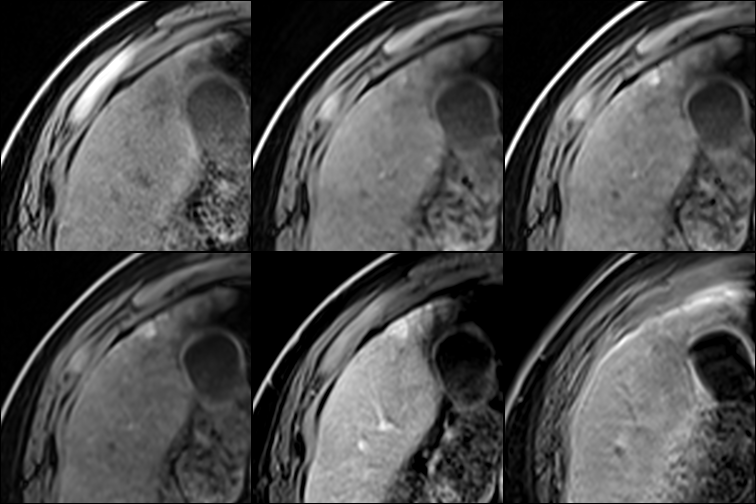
MRI abdomen, liver protocol with extracellular contrast, a panel of six enlarged axial views of the same region.
Top row, left to right: pre-contrast T1; first of three arterial acquisitions; second of three arterial acquisitions. Bottom row: arterial phase, third of three in one breath-hold; portal venous phase; delayed phase.
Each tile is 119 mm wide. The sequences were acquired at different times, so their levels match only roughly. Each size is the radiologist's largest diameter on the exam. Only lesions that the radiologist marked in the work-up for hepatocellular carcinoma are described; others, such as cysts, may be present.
Findings: A nodule of 12 mm in segment V is seen. It is hyperenhancing in the arterial phase. It is brighter than the liver in the portal venous phase and shows no capsule. It is about isointense to the liver in the delayed phase. It is not visible on pre-contrast T1. Washout in the portal venous phase was recorded for this lesion but is not obvious on these views.
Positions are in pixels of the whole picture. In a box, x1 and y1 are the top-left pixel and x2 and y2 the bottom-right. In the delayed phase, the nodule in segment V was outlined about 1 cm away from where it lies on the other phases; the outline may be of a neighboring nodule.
Position of the nodule on the third arterial phase tile: x1=140 y1=321 x2=155 y2=338.
IMPRESSION: Nodule of 12 mm in segment V. Major features: arterial phase hyperenhancement and washout. LR-5, definitely HCC. HCC by imaging criteria.